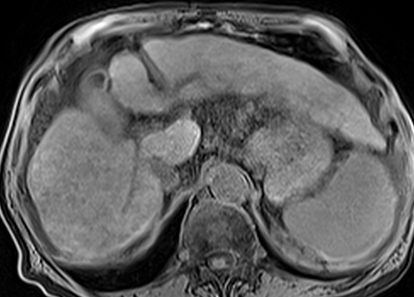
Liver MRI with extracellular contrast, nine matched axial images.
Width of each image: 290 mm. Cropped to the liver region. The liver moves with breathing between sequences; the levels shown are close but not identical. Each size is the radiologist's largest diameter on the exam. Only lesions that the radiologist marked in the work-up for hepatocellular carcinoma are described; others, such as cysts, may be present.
1. Pre-contrast T1 with fat suppression. The observation of 13 mm in segment VII has no correlate on pre-contrast T1.
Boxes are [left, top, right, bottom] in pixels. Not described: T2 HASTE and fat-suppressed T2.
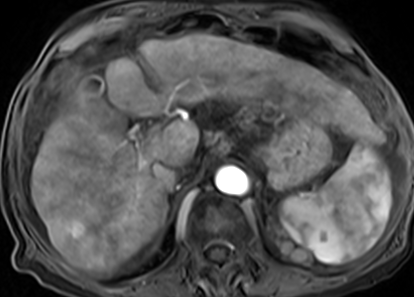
2. Arterial phase T1 with fat suppression. The observation is hyperenhancing in the arterial phase. The observation lies within [71, 222, 85, 238].
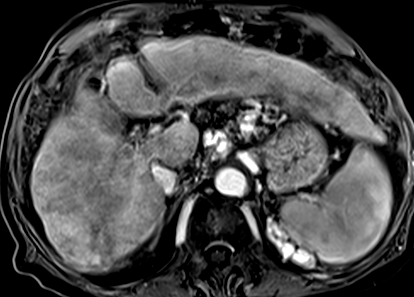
3. T1 fat-sat after contrast, portal venous phase. The observation stays brighter than the liver in the portal venous phase (no washout) and has no enhancing capsule. Position of the observation: [63, 223, 76, 236].
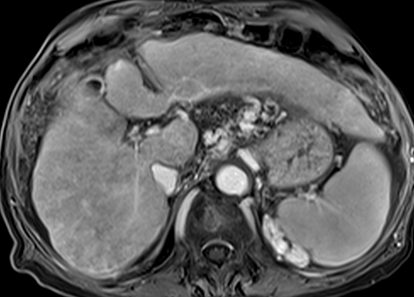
4. Fat-suppressed T1, delayed phase. The observation shows subtle washout in the delayed phase. Bounding box of the observation: [72, 224, 86, 234].
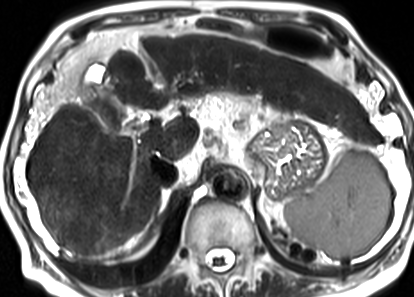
5. T2 HASTE.
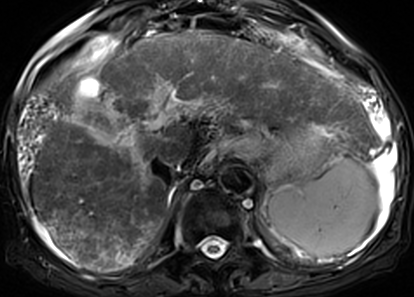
6. T2 fat-sat.
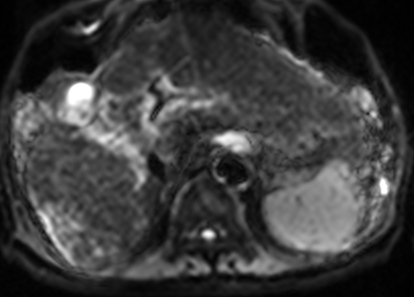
7. Diffusion-weighted, low b-value (b = 50 s/mm²). The observation lies within [71, 224, 86, 233].
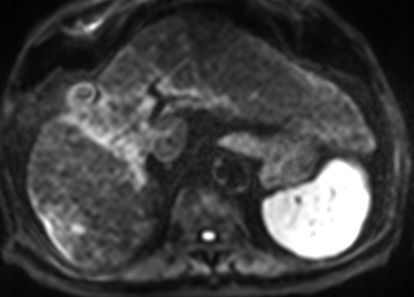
8. Diffusion-weighted, high b-value (b = 800). The observation is brighter than the liver on high b-value diffusion. The observation lies within [71, 224, 86, 233].
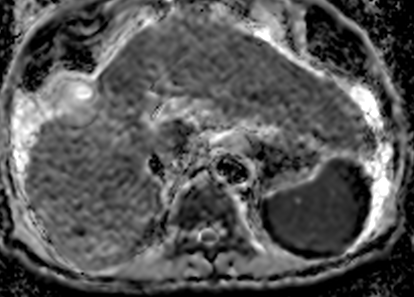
9. Apparent diffusion coefficient map. The observation is dark on the ADC map. Position of the observation: [71, 224, 86, 235].
FINDINGS: It restricts diffusion: bright at high b-value and dark on the ADC map.
IMPRESSION: 13 mm observation in segment VII. Major features: arterial phase hyperenhancement and washout. LR-5 (definitely HCC). Biopsy: moderately differentiated hepatocellular carcinoma.